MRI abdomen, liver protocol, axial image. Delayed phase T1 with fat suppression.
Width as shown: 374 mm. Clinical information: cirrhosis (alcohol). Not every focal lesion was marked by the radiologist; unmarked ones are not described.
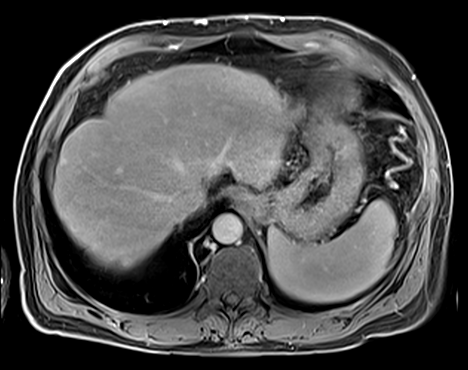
- Findings: A 15 mm lesion in segment 7 is seen. It shows no washout in the delayed phase and has no enhancing capsule. This slice passes off its center.
- Impression: Reading of the full exam: LR-2 (probably benign). Recorded as a hemangioma.